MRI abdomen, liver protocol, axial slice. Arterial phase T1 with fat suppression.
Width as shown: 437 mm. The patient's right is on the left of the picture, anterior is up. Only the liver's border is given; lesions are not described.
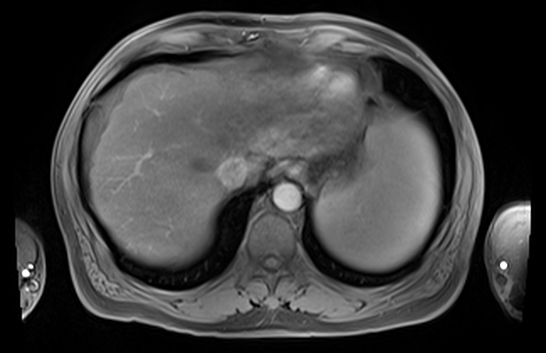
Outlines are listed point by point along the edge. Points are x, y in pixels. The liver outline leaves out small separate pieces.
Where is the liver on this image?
The liver's border passes through 177,62 183,62 185,64 222,64 224,66 244,67 272,84 276,84 293,99 298,106 295,123 281,152 276,160 271,164 268,172 254,184 235,194 223,205 214,229 214,236 212,238 212,244 209,247 209,251 183,273 172,273 170,271 150,268 136,261 118,248 98,223 94,210 91,206 91,202 87,196 86,186 87,166 89,164 89,147 91,145 91,125 104,98 122,84 133,71 143,69 145,67 156,66 158,64 175,64.